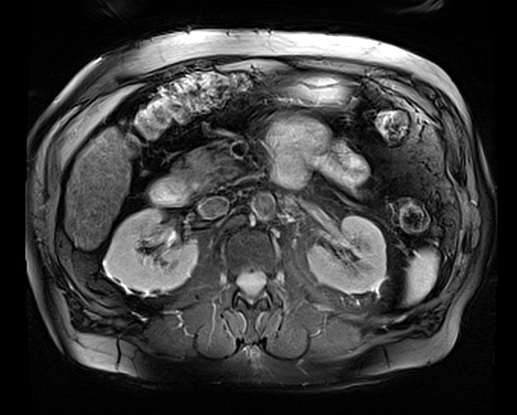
Liver MRI, axial slice.
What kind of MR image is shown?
T2 with fat suppression.
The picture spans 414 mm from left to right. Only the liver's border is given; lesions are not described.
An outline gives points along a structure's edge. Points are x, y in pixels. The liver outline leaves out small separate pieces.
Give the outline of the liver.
The outline of the liver runs through (113, 127) (119, 129) (123, 145) (126, 149) (129, 166) (129, 190) (128, 194) (122, 200) (119, 212) (116, 213) (113, 221) (108, 227) (108, 235) (96, 247) (88, 249) (82, 246) (69, 233) (66, 227) (68, 184) (83, 156) (103, 134).